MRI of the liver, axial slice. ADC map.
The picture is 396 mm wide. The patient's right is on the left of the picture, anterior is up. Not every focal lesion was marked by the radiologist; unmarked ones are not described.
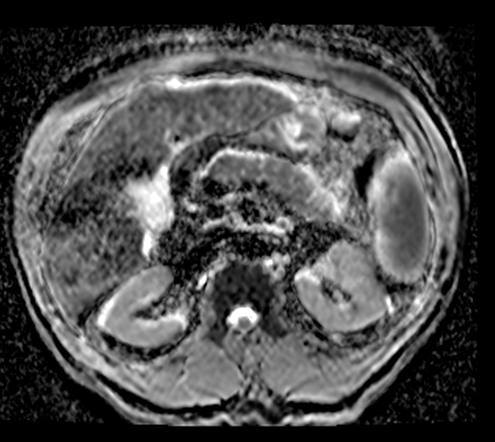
Conclusion: No HCC was found on this exam. Known cirrhosis.